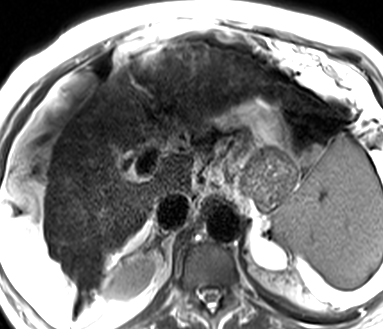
MRI of the liver with gadolinium, nine matched axial images.
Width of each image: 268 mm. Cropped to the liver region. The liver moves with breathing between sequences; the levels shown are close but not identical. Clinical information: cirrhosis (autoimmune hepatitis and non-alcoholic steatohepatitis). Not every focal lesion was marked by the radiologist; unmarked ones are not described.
Image 1 of 9: Single-shot T2 without fat suppression.
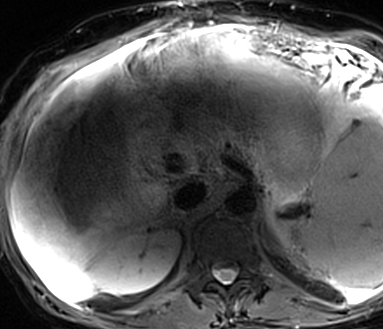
Image 2 of 9: T2 fat-sat. The 18 mm segment 3 lesion cannot be told from the liver on T2.
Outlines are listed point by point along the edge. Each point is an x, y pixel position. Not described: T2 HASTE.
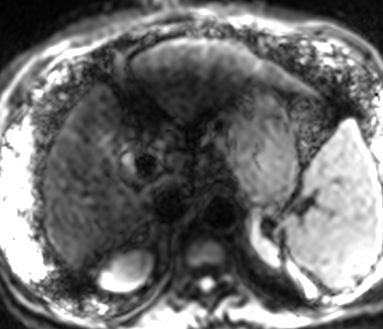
Image 3 of 9: DWI at low b-value (b = 50). Outline of the lesion in segment 3: 174,46 181,46 187,51 178,69 172,69 166,66 164,62 169,49.
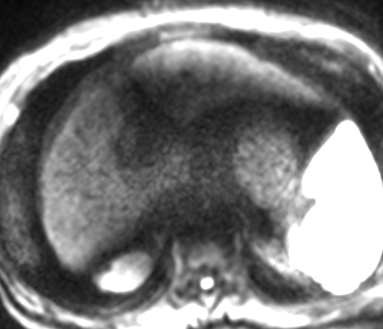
Image 4 of 9: Diffusion-weighted, high b-value (b = 800). The lesion in segment 3 is brighter than the liver on high b-value diffusion. The outline of the lesion in segment 3 runs through 174,46 181,46 187,51 178,69 172,69 166,66 164,62 169,49.
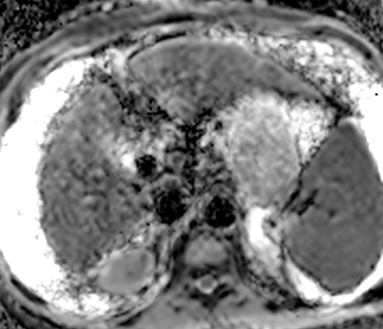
Image 5 of 9: Apparent diffusion coefficient map. The lesion in segment 3 is not visible on the ADC map.
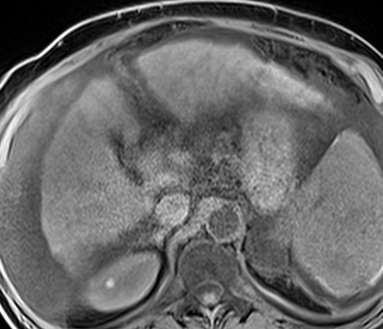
Image 6 of 9: Fat-suppressed T1 before contrast. The lesion in segment 3 is not visible on pre-contrast T1.
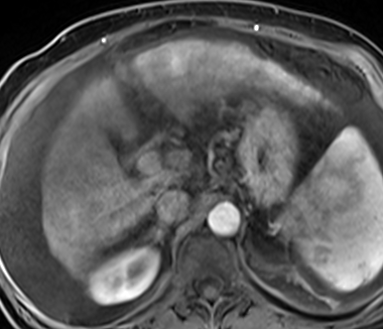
Image 7 of 9: T1 fat-sat after contrast, arterial phase. The lesion in segment 3 enhances more than the liver in the arterial phase. Outline of the lesion in segment 3: 174,58 178,58 181,62 181,73 175,72 171,66 171,62.
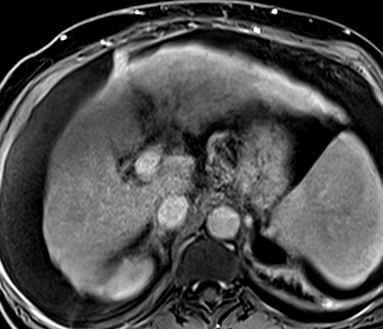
Image 8 of 9: Portal venous phase T1 with fat suppression. The lesion in segment 3 is about isointense to the liver in the portal venous phase. The outline of the lesion in segment 3 runs through 176,60 183,60 185,63 176,69 171,69 169,65.
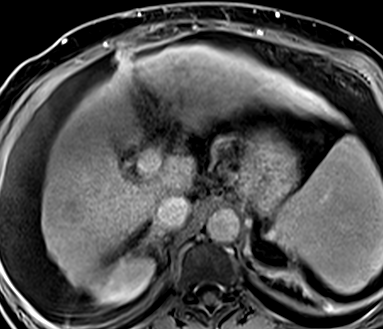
Image 9 of 9: T1 fat-sat after contrast, delayed phase. The lesion in segment 3 shows washout in the delayed phase and has no enhancing capsule. Outline of the lesion in segment 3: 182,60 186,61 184,70 175,70 174,67.
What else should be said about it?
These views pass off its widest part.
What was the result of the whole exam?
Lesion of 18 mm in segment 3. Major features: arterial phase hyperenhancement and washout. LR-5, definitely HCC. HCC by imaging criteria. A further lesion of 15 mm in segment 6 is also in view (LR-5, HCC by imaging).